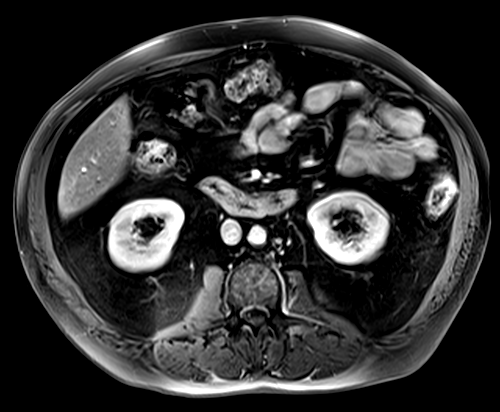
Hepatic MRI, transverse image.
T1 fat-sat after contrast, portal venous phase.
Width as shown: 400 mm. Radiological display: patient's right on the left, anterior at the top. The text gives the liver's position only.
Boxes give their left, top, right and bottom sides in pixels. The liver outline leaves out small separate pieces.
Bounding box of the liver: left=62, top=97, right=128, bottom=214.